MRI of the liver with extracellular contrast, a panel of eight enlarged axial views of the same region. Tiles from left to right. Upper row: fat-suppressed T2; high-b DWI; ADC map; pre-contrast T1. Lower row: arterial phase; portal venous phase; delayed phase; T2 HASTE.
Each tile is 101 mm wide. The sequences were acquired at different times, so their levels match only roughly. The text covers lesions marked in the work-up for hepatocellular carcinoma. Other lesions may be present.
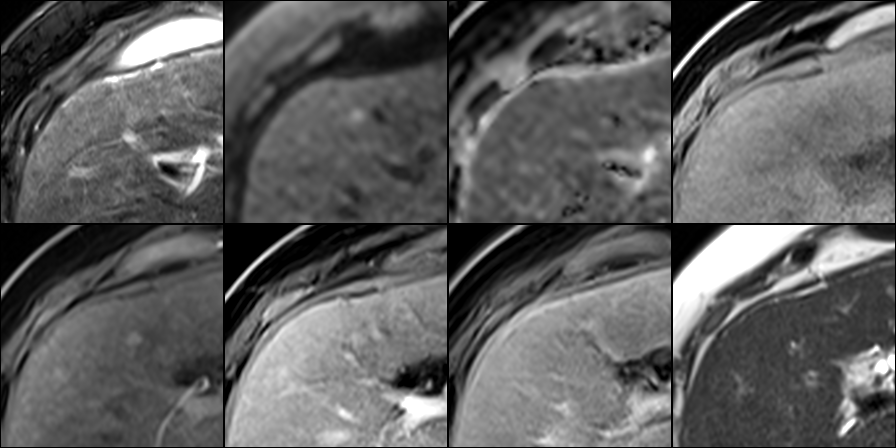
- Findings: This image shows a 9 mm lesion in segment VIII. It is mildly hyperintense on T2. It is brighter than the liver on high b-value diffusion. It shows arterial phase hyperenhancement. It does not wash out in the portal venous phase and has no enhancing capsule. It is not visible on the ADC map, on pre-contrast T1 or in the delayed phase.
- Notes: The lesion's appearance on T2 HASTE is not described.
- Impression: 9 mm lesion in segment VIII. LI-RADS category LR-4 (probably HCC). The major features alone give LR-3; ancillary features allow a step up to LR-4. Recorded as a presumed dysplastic nodule; not diagnosed as HCC.